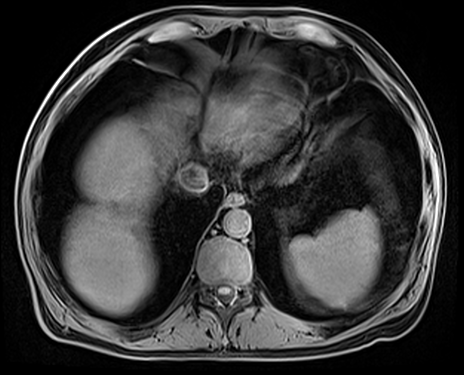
Liver MRI, fat-suppressed T1 before contrast, seven axial slices through the liver from superior to inferior.
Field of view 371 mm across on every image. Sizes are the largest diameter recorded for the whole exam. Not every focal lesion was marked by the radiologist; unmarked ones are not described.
(1/7)
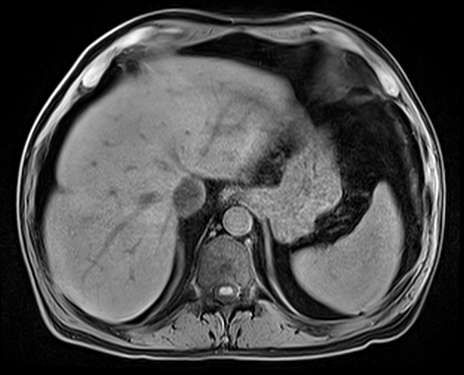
(2/7)
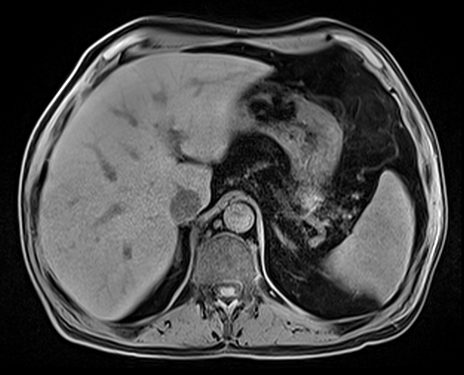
(3/7)
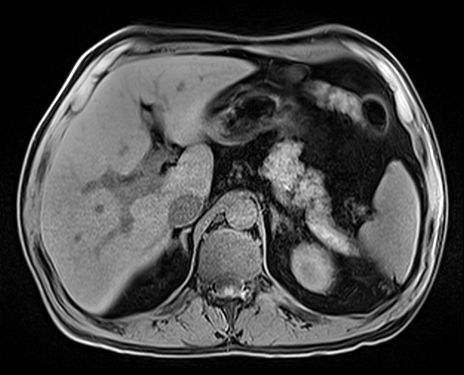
(4/7)
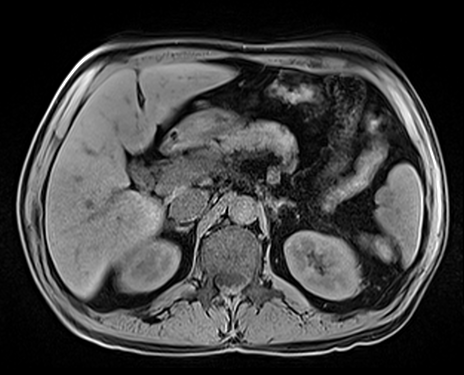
(5/7)
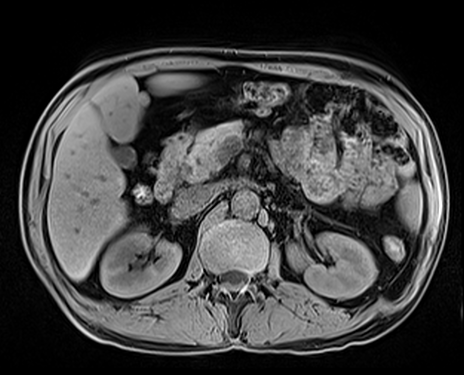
(6/7)
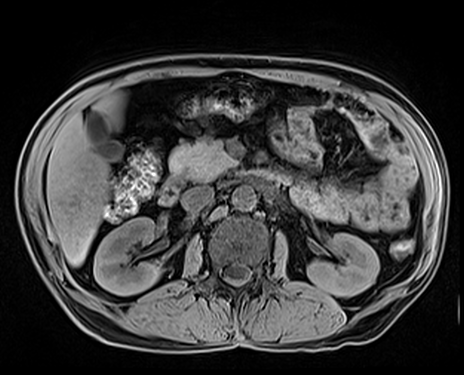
(7/7)
Conclusion: This patient had no HCC. The liver is cirrhotic.